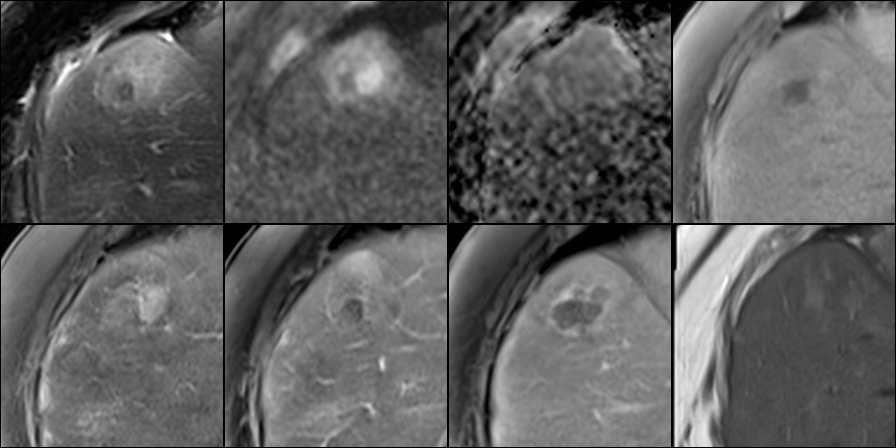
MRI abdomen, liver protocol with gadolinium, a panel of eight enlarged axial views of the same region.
Top row, left to right: fat-suppressed T2; high-b DWI; ADC map; pre-contrast T1. Bottom row: arterial phase; portal venous phase; delayed phase; T2 HASTE.
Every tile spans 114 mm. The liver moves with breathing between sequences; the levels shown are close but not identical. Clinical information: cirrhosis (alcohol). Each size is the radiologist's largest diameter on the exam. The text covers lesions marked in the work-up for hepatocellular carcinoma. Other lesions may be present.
A lesion of 5.7 cm in segment VIII is seen. It has high signal on T2. It is hyperintense on high b-value diffusion. It has a higher ADC than the liver. It has nearly the same signal as the liver on pre-contrast T1. It shows arterial phase hyperenhancement. It shows subtle washout in the portal venous phase. It shows washout in the delayed phase and has an enhancing capsule. It is bright on both diffusion and the ADC map, so it does not restrict diffusion. It is cut away from its widest part on these views.
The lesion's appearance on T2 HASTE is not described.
Further features on the exam: mosaic architecture and fat in the lesion. LR-5, definitely HCC. HCC by imaging criteria.